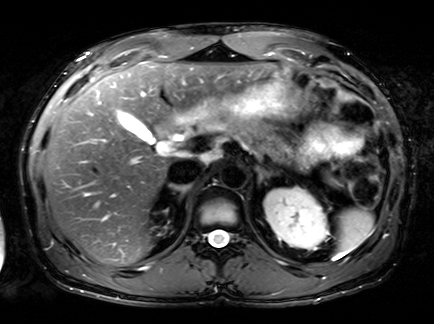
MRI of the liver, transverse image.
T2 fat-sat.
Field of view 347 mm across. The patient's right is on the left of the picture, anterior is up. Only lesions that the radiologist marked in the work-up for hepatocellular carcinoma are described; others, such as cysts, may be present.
- Impression: This patient had no HCC. Chronic liver disease without cirrhosis.
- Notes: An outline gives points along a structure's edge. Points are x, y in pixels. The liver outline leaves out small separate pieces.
The outline of the liver runs through (144, 64) (175, 64) (177, 66) (196, 67) (260, 66) (262, 64) (274, 64) (274, 66) (260, 78) (247, 83) (218, 89) (181, 105) (173, 104) (162, 85) (160, 87) (159, 98) (169, 108) (169, 111) (151, 125) (148, 125) (137, 112) (131, 109) (121, 106) (115, 106) (111, 109) (113, 120) (123, 131) (131, 134) (141, 141) (158, 158) (169, 158) (170, 164) (164, 179) (157, 189) (149, 211) (149, 244) (147, 248) (140, 255) (125, 261) (108, 261) (95, 256) (88, 251) (59, 223) (53, 210) (47, 181) (48, 155) (65, 115) (90, 88) (113, 76).